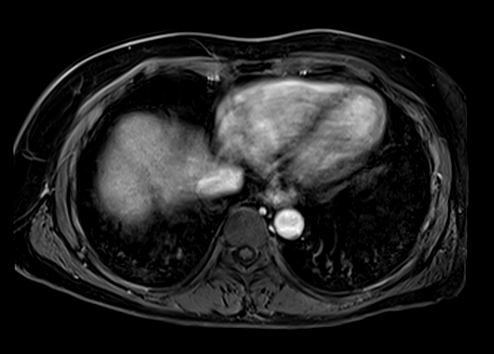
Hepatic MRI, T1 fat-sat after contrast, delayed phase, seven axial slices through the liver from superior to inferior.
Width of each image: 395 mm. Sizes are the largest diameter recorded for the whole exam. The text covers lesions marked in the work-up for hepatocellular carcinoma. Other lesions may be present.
Image 1 of 7
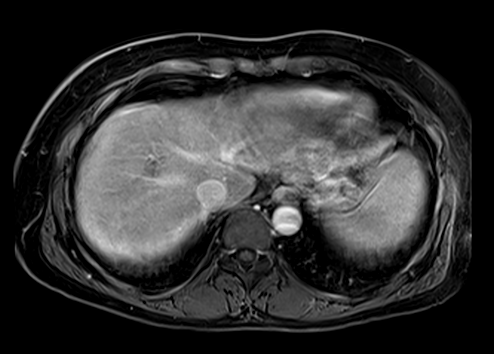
Image 2 of 7: A 37 mm observation in segment 2 is about isointense to the liver in the delayed phase and has no enhancing capsule.
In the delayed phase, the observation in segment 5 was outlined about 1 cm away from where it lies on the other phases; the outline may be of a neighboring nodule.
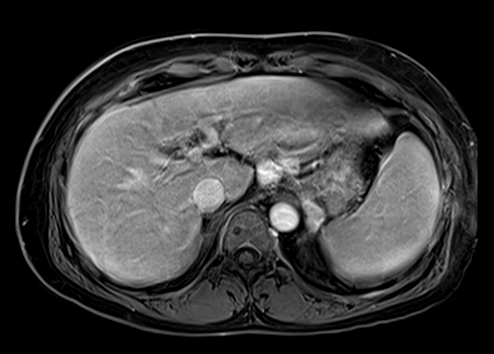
Image 3 of 7
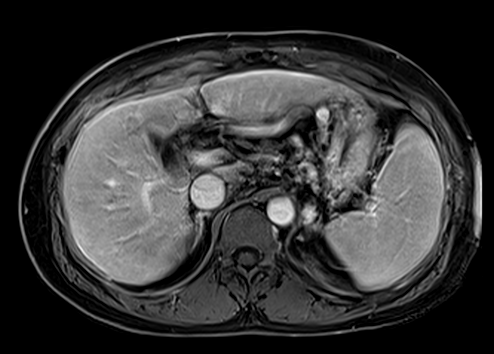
Image 4 of 7
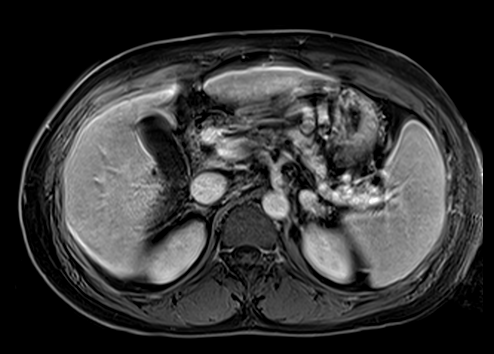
Image 5 of 7
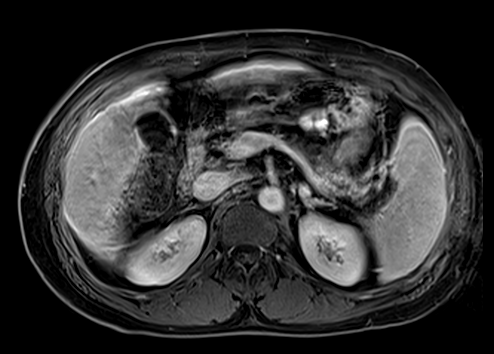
Image 6 of 7: A 12 mm observation in segment 5 has nearly the same signal as the liver in the delayed phase.
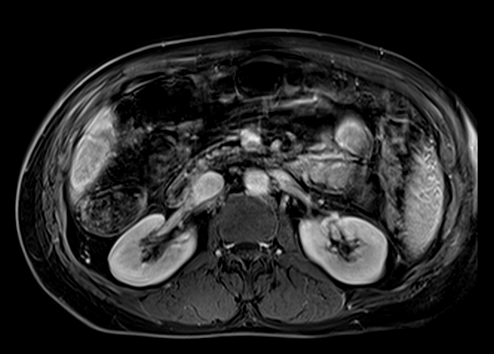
Image 7 of 7
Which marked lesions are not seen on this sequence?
The observation of 12 mm in segment 4 has no correlate in the delayed phase. The 9 mm segment 8 observation cannot be told from the liver in the delayed phase. The 6 mm segment 6 observation is not visible in the delayed phase.
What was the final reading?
Five lesions marked on this exam: 6 mm observation in segment 6, LR-4, presumed dysplastic nodule; observation of 37 mm in segment 2, LR-5, HCC by imaging; observation of 12 mm in segment 5, LR-5, HCC by imaging; 9 mm segment 8 observation, LR-4, presumed dysplastic nodule; 12 mm observation in segment 4, LR-4, presumed dysplastic nodule. Recorded pattern: multiple tumors; Barcelona criteria: beyond early stage. The liver is cirrhotic. Background liver as recorded for the exam: mild cirrhotic distortion and varices as a sign of portal hypertension.